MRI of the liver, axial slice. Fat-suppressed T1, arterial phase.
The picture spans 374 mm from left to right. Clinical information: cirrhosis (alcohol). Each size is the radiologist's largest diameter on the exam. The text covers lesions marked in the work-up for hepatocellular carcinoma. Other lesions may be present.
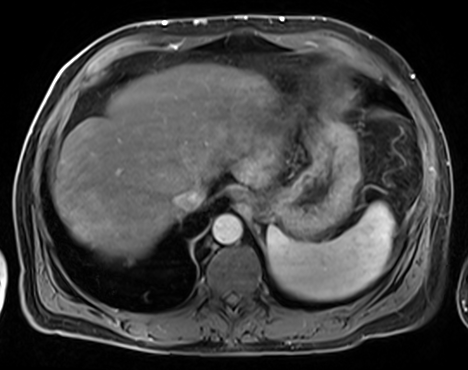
- Findings: 15 mm segment 7 lesion. It is darker than the liver in the arterial phase. It is cut away from its widest part here.
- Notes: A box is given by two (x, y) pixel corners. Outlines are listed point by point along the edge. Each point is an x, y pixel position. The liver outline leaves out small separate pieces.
- Position: The lesion lies within (124, 255)-(134, 265).
- Impression: With all sequences, the radiologist's category is LR-2, probably benign. Final label: hemangioma.
The liver's border passes through (200, 63) (249, 70) (262, 77) (274, 90) (279, 100) (281, 116) (282, 157) (280, 164) (272, 178) (263, 187) (257, 187) (240, 179) (235, 175) (231, 165) (220, 171) (209, 182) (207, 188) (205, 188) (203, 180) (198, 177) (189, 186) (178, 192) (169, 202) (175, 207) (185, 211) (186, 214) (184, 214) (159, 237) (152, 252) (146, 259) (135, 266) (121, 266) (89, 249) (63, 220) (56, 201) (56, 171) (60, 150) (66, 138) (77, 125) (90, 118) (102, 118) (109, 120) (110, 116) (108, 109) (111, 100) (117, 92) (127, 85) (156, 76) (169, 70).